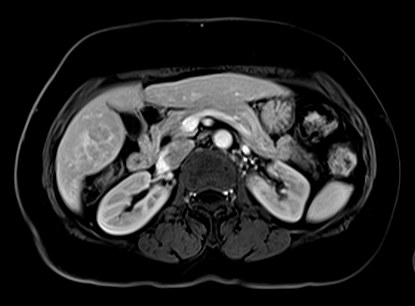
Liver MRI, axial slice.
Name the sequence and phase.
T1 fat-sat after contrast, portal venous phase.
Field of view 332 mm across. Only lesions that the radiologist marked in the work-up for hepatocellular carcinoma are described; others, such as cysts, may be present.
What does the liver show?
This image shows a 47 mm lesion in segment V. It is partly darker than the liver in the portal venous phase (subtle washout). The radiologist also recorded an enhancing capsule in the portal venous phase.
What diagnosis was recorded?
With all sequences, the radiologist's category is LI-RADS category LR-5 (definitely HCC). Tissue diagnosis: well differentiated HCC.